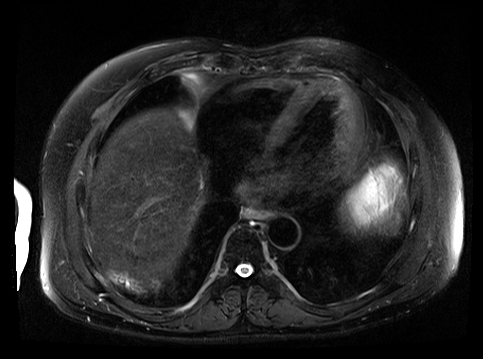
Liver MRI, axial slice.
T2 with fat suppression.
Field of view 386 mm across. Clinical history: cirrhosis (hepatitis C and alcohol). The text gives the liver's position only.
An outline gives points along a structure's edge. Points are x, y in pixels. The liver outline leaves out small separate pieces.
The liver's border passes through 145,111 164,111 171,113 180,122 188,137 196,174 195,195 190,220 180,242 173,265 162,278 157,278 152,281 145,281 138,278 128,268 119,268 114,270 107,267 100,259 93,235 93,177 102,164 110,141 114,135 135,116.